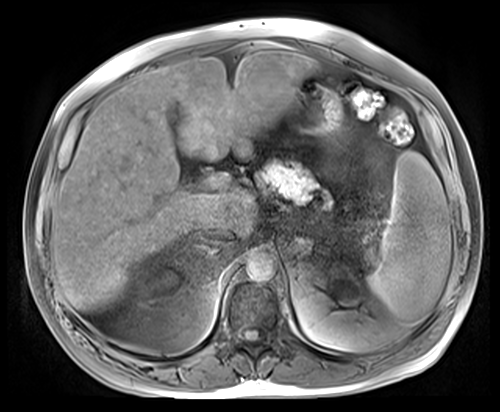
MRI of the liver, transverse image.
Pre-contrast T1 with fat suppression.
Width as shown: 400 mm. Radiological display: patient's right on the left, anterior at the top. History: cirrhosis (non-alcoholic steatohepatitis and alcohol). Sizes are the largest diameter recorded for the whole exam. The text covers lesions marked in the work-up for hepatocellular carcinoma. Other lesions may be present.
Findings: 4.2 cm lesion in segment III. It is about isointense to the liver on pre-contrast T1.
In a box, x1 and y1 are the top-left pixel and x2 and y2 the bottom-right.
Bounding box of the lesion: x1=249 y1=63 x2=289 y2=104.
Impression: On the whole exam it was read as LR-5 (definitely HCC). Diagnosed as hepatocellular carcinoma on imaging.